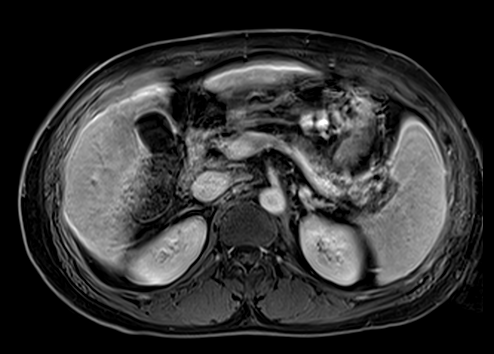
Hepatic MRI, axial image.
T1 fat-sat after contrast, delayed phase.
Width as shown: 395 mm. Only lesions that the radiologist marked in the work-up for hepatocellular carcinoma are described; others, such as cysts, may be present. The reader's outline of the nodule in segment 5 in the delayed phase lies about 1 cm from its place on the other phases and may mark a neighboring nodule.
Description: This image shows a segment 5 nodule. It has nearly the same signal as the liver in the delayed phase.